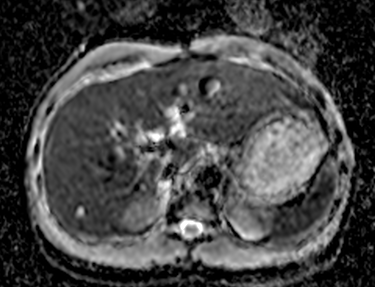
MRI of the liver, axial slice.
Apparent diffusion coefficient map.
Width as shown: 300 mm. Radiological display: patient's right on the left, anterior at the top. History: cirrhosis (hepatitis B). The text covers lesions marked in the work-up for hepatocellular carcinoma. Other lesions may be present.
This image shows a nodule of 14 mm in segment 5. It can be seen on the ADC map. 12 mm segment 2 nodule. It can be seen on the ADC map. There is a nodule of 18 mm in segment 2. It can be seen on the ADC map.